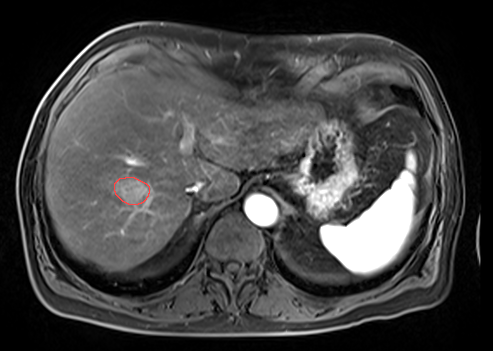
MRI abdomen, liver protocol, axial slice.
Arterial phase T1 with fat suppression.
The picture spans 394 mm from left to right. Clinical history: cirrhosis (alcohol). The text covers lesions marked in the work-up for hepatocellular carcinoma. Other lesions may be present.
FINDINGS: A 30 mm lesion in segment VII is seen. It is hyperenhancing in the arterial phase.
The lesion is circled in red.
Summary: With all sequences, the radiologist's category is LR-5, definitely HCC. Biopsy: poorly differentiated hepatocellular carcinoma.